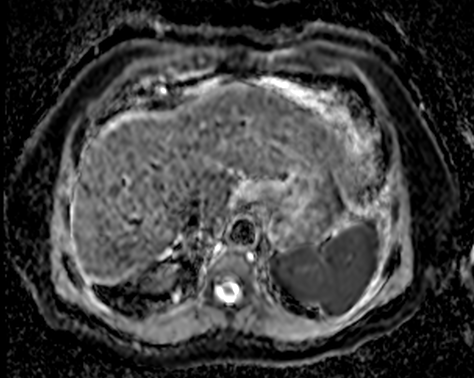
Hepatic MRI, transverse image.
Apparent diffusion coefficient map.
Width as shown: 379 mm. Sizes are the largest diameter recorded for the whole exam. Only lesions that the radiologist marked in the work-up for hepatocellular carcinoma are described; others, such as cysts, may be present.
FINDINGS: Lesion of 6.3 cm in segments 5, 6, 7 and 8. It is visible on the ADC map. This slice passes off its center.
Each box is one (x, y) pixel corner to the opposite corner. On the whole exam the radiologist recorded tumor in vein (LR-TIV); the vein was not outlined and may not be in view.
The lesion lies within (74, 198) to (101, 242).